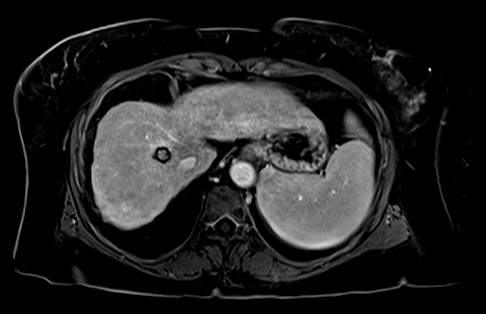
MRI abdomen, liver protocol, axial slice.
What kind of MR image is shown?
Fat-suppressed T1, delayed phase.
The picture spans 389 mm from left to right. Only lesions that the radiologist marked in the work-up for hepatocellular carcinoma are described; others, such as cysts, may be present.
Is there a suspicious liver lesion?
A 1.1 cm lesion in segment 8 is seen. It shows no washout in the delayed phase and has no enhancing capsule.
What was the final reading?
Reading of the full exam: LI-RADS LR-3. The radiologist's working diagnosis was a dysplastic nodule.